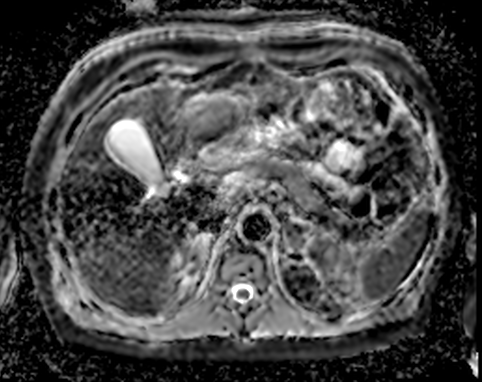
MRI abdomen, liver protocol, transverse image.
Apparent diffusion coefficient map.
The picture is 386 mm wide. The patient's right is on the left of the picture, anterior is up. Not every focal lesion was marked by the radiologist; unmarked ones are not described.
There is an observation of 62 mm in segments II and III. It is visible on the ADC map. It is cut away from its widest part here.
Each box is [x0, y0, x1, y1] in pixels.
Position of the observation: [189, 100, 231, 135]. On the whole exam it was read as LR-5, definitely HCC. Diagnosed as hepatocellular carcinoma on imaging.